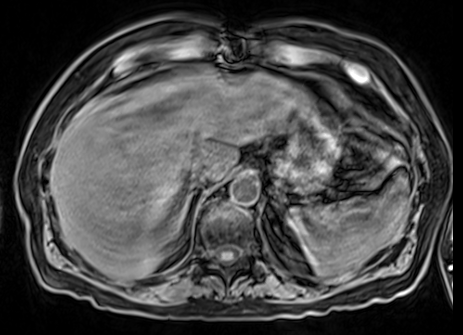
Liver MRI, transverse image.
Unenhanced T1 fat-sat.
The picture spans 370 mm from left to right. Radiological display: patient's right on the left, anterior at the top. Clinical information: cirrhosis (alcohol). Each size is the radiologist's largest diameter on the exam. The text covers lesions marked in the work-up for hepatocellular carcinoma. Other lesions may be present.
Reading: This image shows a lesion in segments 2 and 4. It is about isointense to the liver on pre-contrast T1.
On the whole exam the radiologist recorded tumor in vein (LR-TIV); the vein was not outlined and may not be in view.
IMPRESSION: Biopsy: well differentiated hepatocellular carcinoma.